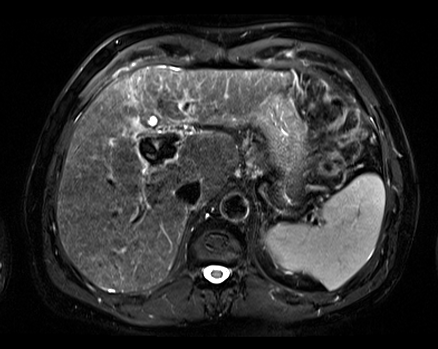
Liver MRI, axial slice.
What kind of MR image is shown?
T2 fat-sat.
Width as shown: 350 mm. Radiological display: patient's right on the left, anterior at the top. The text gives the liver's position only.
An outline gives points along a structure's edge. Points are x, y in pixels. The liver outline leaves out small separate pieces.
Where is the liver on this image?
The outline of the liver runs through (149, 68) (169, 68) (184, 72) (278, 72) (285, 74) (285, 80) (267, 91) (238, 126) (181, 120) (160, 128) (145, 130) (137, 136) (135, 150) (138, 162) (141, 170) (148, 176) (155, 176) (174, 165) (184, 150) (187, 140) (194, 134) (215, 134) (227, 138) (234, 147) (235, 163) (217, 190) (203, 203) (199, 202) (201, 181) (195, 178) (182, 181) (173, 192) (173, 200) (178, 204) (187, 205) (188, 213) (167, 269) (158, 280) (135, 288) (109, 288) (96, 283) (80, 269) (66, 248) (60, 228) (62, 182) (74, 139) (85, 112) (102, 95) (103, 91) (115, 82).